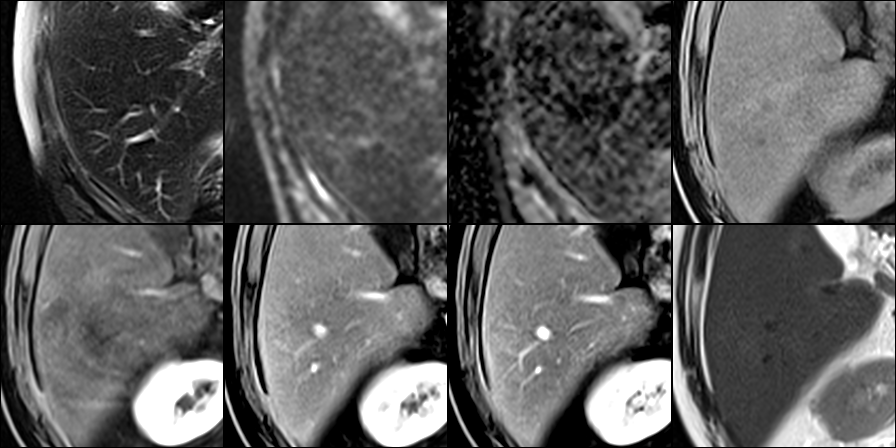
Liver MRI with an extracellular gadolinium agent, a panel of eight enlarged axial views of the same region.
Tiles from left to right. Upper row: fat-suppressed T2; high-b DWI; ADC map; pre-contrast T1. Lower row: arterial phase; portal venous phase; delayed phase; T2 HASTE.
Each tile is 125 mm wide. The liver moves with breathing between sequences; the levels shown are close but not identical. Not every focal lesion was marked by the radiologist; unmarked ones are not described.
No HCC was found on this exam. The liver is cirrhotic.